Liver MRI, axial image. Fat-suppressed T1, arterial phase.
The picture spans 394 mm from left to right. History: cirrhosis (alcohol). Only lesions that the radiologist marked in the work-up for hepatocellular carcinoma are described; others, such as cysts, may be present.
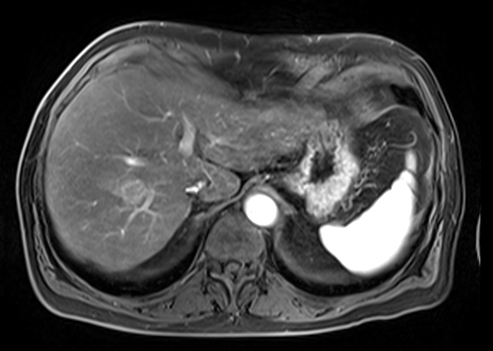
30 mm lesion in segment 7. It is hyperenhancing in the arterial phase.
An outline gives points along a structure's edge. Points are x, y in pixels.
The outline of the lesion runs through 126,180 133,180 146,187 146,192 142,199 137,201 129,201 118,193 117,184 120,181.